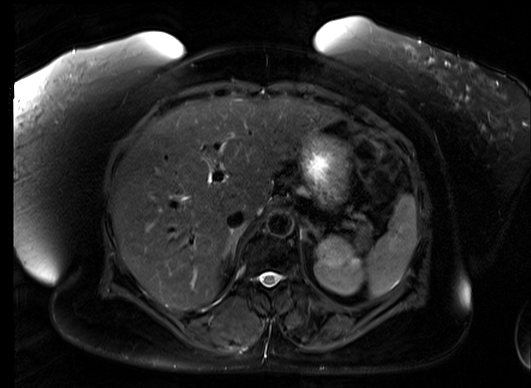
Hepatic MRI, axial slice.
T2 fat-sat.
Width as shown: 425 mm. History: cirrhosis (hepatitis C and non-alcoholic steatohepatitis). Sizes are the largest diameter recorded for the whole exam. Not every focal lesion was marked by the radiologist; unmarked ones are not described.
Reading: There is a lesion of 30 mm in segment 7. It is mildly hyperintense on T2. It is cut away from its widest part here.
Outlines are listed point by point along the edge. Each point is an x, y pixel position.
Outline of the lesion: (202, 237) (206, 237) (210, 241) (210, 249) (206, 253) (201, 253) (196, 248) (197, 239).
IMPRESSION: On the whole exam it was read as LR-5, definitely HCC. Biopsy: well differentiated hepatocellular carcinoma.